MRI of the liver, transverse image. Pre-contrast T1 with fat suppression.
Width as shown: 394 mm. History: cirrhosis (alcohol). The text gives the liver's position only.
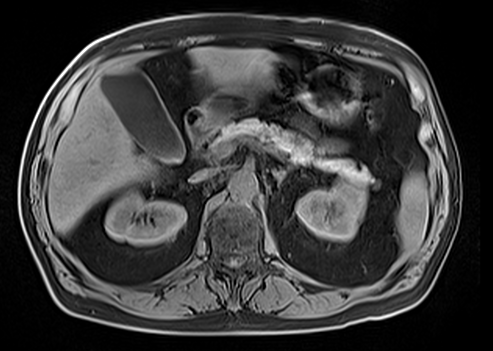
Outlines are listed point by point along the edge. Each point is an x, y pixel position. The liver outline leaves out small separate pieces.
The liver's border passes through (97, 74) (99, 74) (99, 89) (102, 95) (112, 110) (117, 114) (117, 118) (123, 127) (129, 133) (132, 143) (157, 174) (147, 181) (130, 185) (109, 196) (102, 203) (91, 209) (87, 215) (79, 221) (76, 229) (74, 229) (71, 234) (63, 234) (54, 225) (49, 213) (50, 169) (57, 152) (58, 143) (69, 126) (69, 121) (74, 110) (75, 100) (86, 84). Another part of it: (193, 49) (260, 50) (270, 62) (267, 77) (251, 90) (221, 92) (214, 89) (204, 78) (197, 60) (191, 54) (188, 54) (188, 52).